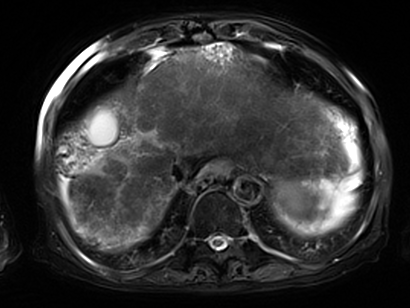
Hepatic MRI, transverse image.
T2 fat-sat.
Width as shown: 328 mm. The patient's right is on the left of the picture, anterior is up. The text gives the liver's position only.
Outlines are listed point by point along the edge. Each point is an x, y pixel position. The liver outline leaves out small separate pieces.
Liver outline: (191, 52) (199, 54) (216, 52) (252, 72) (275, 78) (279, 77) (327, 122) (336, 143) (345, 155) (347, 168) (328, 170) (325, 173) (317, 171) (315, 173) (298, 173) (296, 171) (263, 170) (224, 152) (182, 155) (178, 159) (173, 158) (167, 167) (171, 183) (170, 190) (148, 225) (126, 241) (107, 241) (95, 237) (80, 222) (72, 206) (72, 185) (75, 174) (80, 169) (91, 165) (100, 154) (120, 146) (130, 136) (138, 122) (135, 102) (141, 78) (159, 64).